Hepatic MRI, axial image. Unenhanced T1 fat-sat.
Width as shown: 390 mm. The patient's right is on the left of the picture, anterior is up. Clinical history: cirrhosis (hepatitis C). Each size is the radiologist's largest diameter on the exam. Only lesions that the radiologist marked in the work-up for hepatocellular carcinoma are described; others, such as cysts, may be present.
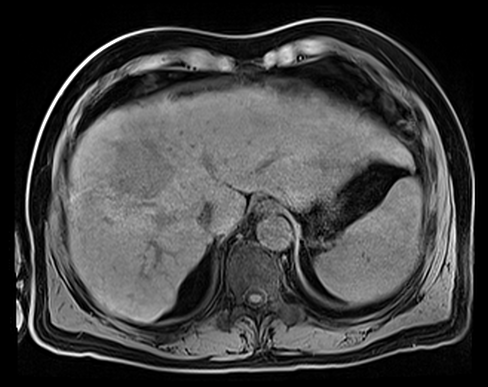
- Findings: Lesion of 70 mm in segment 8. It is hypointense on pre-contrast T1. This slice passes off its center.
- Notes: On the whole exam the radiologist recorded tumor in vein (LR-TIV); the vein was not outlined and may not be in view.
- Impression: Recorded diagnosis: HCC.